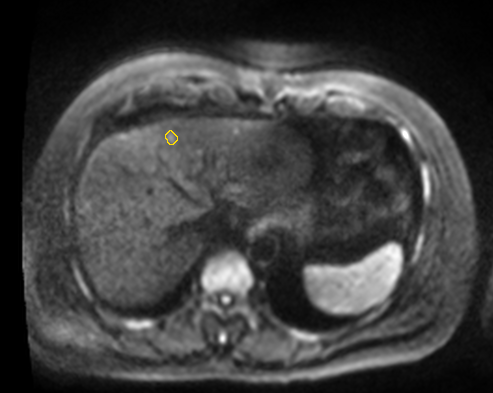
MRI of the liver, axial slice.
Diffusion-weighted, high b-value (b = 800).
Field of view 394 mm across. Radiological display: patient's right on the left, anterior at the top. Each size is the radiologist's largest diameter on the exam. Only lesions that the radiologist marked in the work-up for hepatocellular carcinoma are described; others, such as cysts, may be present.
Reading: A 9 mm segment IV lesion is seen. It is brighter than the liver on high b-value diffusion.
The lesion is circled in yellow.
Conclusion: With all sequences, the radiologist's category is LI-RADS category LR-4 (probably HCC). Recorded as a presumed dysplastic nodule; not diagnosed as HCC.